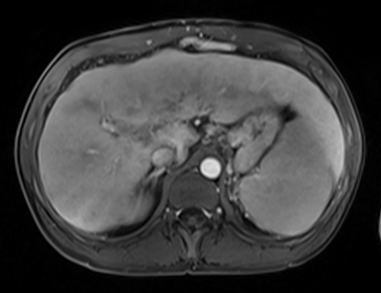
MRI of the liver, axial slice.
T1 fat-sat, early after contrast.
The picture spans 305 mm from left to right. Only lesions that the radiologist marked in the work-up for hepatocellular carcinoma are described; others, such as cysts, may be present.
No hepatocellular carcinoma was diagnosed in this patient. Known cirrhosis.